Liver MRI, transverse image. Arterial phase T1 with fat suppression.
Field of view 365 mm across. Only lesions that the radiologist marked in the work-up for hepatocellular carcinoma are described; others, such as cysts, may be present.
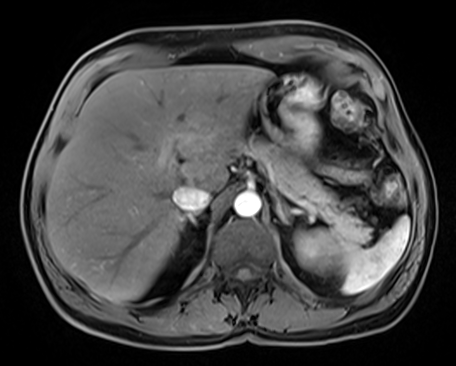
IMPRESSION: No hepatocellular carcinoma was diagnosed in this patient. No cirrhosis was recorded.
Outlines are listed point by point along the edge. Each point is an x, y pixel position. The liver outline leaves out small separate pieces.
The liver's border passes through (225, 64) (263, 68) (276, 76) (256, 95) (244, 115) (240, 149) (222, 168) (228, 174) (227, 177) (217, 190) (208, 190) (200, 186) (185, 185) (179, 186) (173, 192) (171, 195) (171, 202) (177, 209) (182, 211) (182, 218) (178, 226) (175, 240) (163, 265) (134, 298) (113, 297) (102, 292) (65, 265) (52, 238) (49, 216) (49, 197) (57, 164) (75, 131) (86, 104) (103, 83) (111, 77) (126, 70) (133, 68).